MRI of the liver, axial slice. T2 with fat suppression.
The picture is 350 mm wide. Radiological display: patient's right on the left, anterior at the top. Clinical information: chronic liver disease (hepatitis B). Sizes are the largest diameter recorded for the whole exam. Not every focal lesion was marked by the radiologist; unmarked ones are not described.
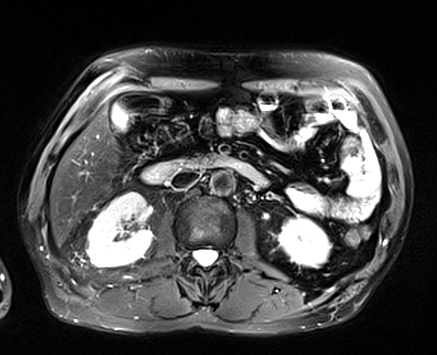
No HCC was found on this exam.
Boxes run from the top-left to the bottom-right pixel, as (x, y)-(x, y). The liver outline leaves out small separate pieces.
The liver lies within (51, 105)-(115, 248).